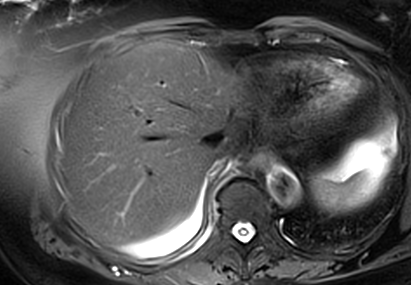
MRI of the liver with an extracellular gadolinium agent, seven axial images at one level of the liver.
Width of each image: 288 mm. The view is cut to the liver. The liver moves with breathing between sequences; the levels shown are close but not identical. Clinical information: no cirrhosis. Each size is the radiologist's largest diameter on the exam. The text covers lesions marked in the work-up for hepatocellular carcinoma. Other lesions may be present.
Image 1 of 7: Fat-suppressed T2.
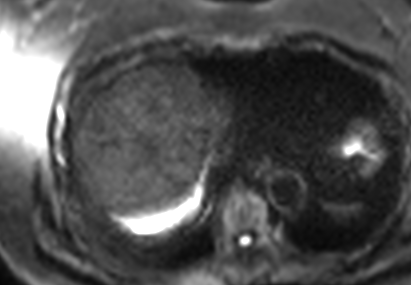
Image 2 of 7: Diffusion-weighted, high b-value (b = 800 s/mm²).
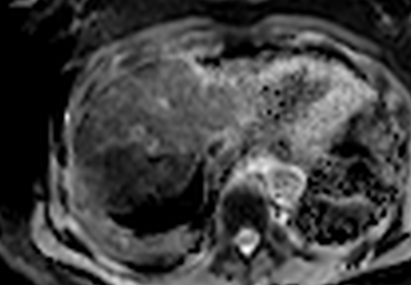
Image 3 of 7: Apparent diffusion coefficient map.
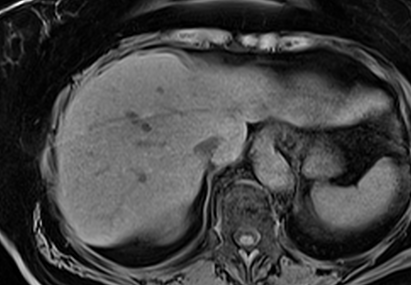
Image 4 of 7: Unenhanced T1 fat-sat.
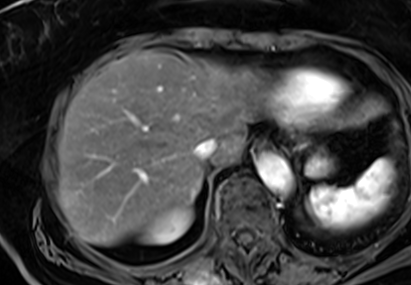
Image 5 of 7: Fat-suppressed T1, arterial phase.
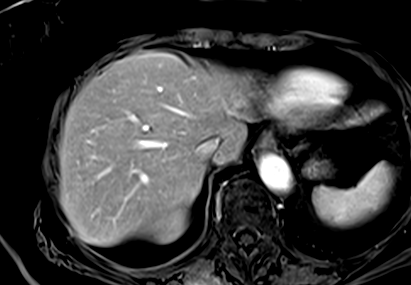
Image 6 of 7: Portal venous phase T1 with fat suppression.
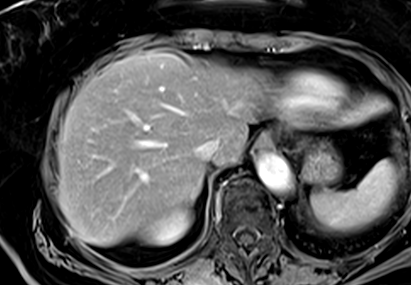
Image 7 of 7: Delayed phase T1 with fat suppression.
{"impression": "No hepatocellular carcinoma was diagnosed in this patient."}